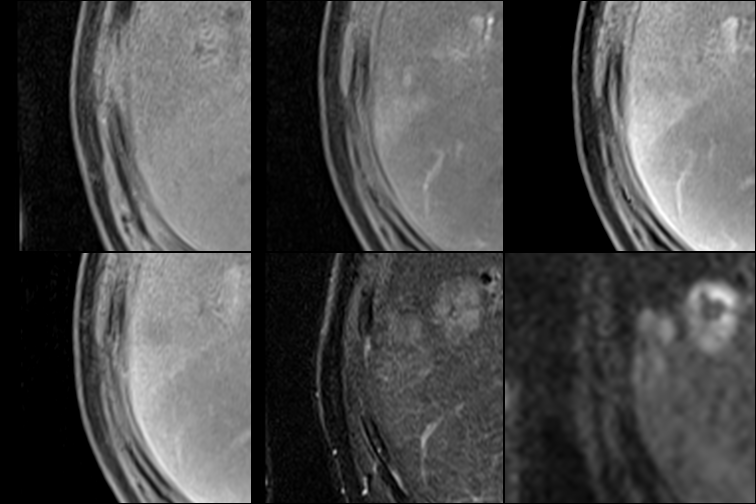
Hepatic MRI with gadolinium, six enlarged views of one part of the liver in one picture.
Top row, left to right: pre-contrast T1; arterial phase; portal venous phase. Bottom row: delayed phase; fat-suppressed T2; high-b DWI.
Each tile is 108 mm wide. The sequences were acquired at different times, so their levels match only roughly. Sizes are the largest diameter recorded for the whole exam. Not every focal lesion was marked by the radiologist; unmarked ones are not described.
Reading: There is a nodule of 21 mm in segment 8. It has nearly the same signal as the liver on pre-contrast T1. It is about isointense to the liver in the arterial phase. It washes out in the portal venous phase. It shows washout in the delayed phase. It is mildly hyperintense on T2. An enhancing capsule was recorded for this lesion. Arterial phase hyperenhancement was recorded for this lesion but is not obvious on these views.
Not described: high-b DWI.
Conclusion: 21 mm nodule in segment 8. Major LI-RADS features recorded: arterial phase hyperenhancement, washout and an enhancing capsule. LI-RADS category LR-5 (definitely HCC). Diagnosed as hepatocellular carcinoma on imaging. Another marked finding is a 37 mm mass in segment 8 (LR-5, biopsy-proven HCC).